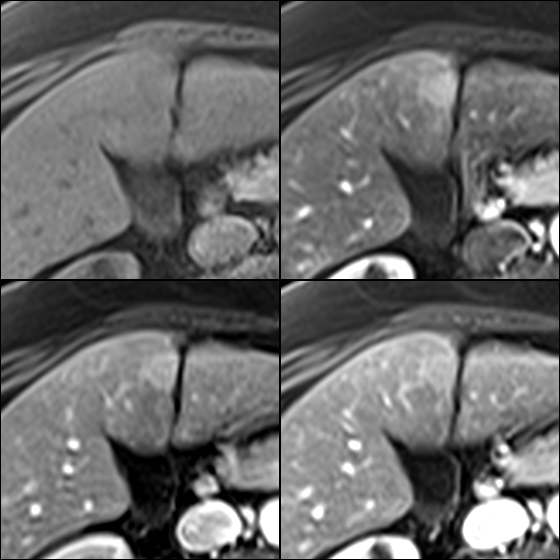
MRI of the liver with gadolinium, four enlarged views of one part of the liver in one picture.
Top row, left to right: pre-contrast T1; arterial phase. Bottom row: portal venous phase; delayed phase.
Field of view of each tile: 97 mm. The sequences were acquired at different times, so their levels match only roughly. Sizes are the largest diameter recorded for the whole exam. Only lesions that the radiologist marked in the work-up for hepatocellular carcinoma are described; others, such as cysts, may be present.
Description: There is a nodule of 1.4 cm in segment IV. It is about isointense to the liver on pre-contrast T1. It is hyperenhancing in the arterial phase. It is brighter than the liver in the portal venous phase. It is brighter than the liver in the delayed phase. An enhancing capsule was recorded for this lesion. Washout was recorded for this lesion but is not obvious on these views.
Conclusion: 1.4 cm nodule in segment IV. Major LI-RADS features recorded: arterial phase hyperenhancement, washout and an enhancing capsule. LI-RADS category LR-5 (definitely HCC). Biopsy: well differentiated hepatocellular carcinoma.